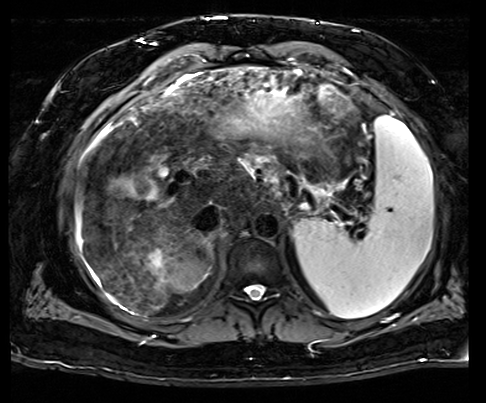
Hepatic MRI, axial slice.
T2 with fat suppression.
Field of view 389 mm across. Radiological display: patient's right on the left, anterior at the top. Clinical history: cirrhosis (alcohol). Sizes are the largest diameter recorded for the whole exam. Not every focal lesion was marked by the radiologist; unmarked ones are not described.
Summary: This patient had no HCC.